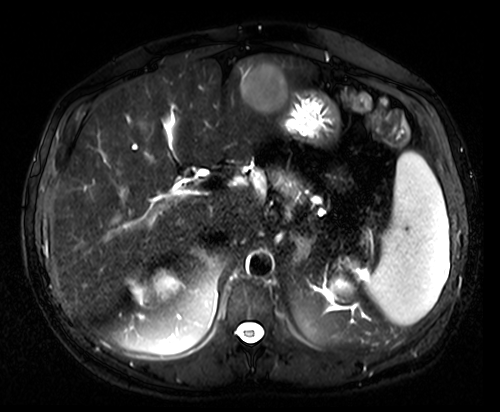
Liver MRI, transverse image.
T2 fat-sat.
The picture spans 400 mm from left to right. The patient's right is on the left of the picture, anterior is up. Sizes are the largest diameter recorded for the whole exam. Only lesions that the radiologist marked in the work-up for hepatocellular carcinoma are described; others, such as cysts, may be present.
{"findings": "This image shows a 4.2 cm segment III lesion. It is brighter than the liver on T2."}